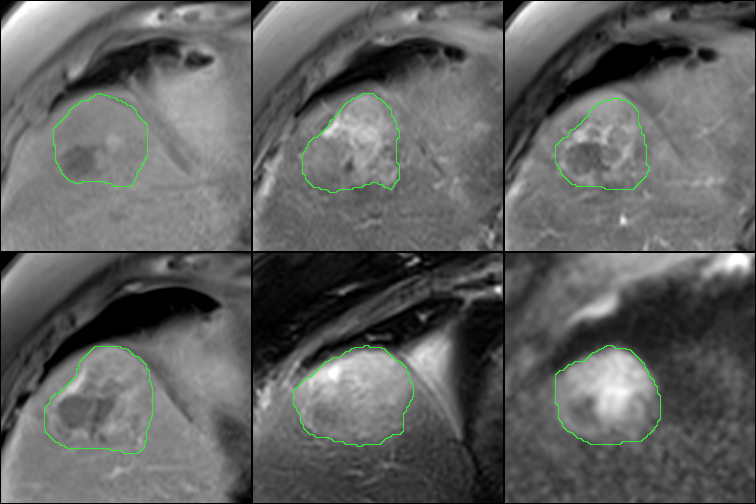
Hepatic MRI with gadolinium, six enlarged views of one part of the liver in one picture.
Tiles from left to right. Upper row: pre-contrast T1; arterial phase; portal venous phase. Lower row: delayed phase; fat-suppressed T2; high-b DWI.
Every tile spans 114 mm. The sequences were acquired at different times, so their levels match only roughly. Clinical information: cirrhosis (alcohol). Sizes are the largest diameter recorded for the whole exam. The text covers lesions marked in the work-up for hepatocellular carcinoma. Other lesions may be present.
This image shows a 57 mm segment VIII lesion. It has nearly the same signal as the liver on pre-contrast T1. It is hyperenhancing in the arterial phase. It has nearly the same signal as the liver in the portal venous phase. It is darker than the liver in the delayed phase (washout) and has an enhancing capsule. It has high signal on T2. It is brighter than the liver on high b-value diffusion.
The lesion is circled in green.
Further features on the exam: mosaic architecture and fat in the lesion. LR-5, definitely HCC. HCC by imaging criteria.